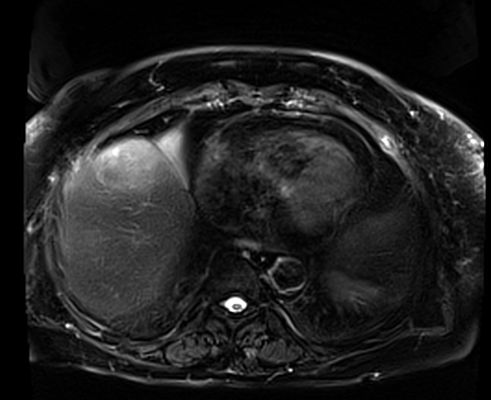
MRI of the liver, axial image.
T2 fat-sat.
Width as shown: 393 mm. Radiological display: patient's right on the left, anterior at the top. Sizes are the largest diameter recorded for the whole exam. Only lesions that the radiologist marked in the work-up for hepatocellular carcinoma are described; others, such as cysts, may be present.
FINDINGS: There is a 5.7 cm mass in segment VIII. It is brighter than the liver on T2.
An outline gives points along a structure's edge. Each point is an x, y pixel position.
Outline of the mass: 133,138 143,139 156,152 158,166 153,174 153,183 141,190 131,191 102,184 94,169 94,162 112,146 126,139.
Impression: Reading of the full exam: LI-RADS LR-5. Diagnosed as hepatocellular carcinoma on imaging.